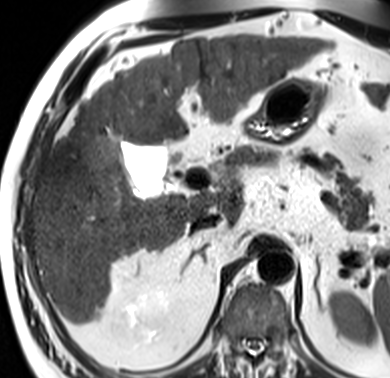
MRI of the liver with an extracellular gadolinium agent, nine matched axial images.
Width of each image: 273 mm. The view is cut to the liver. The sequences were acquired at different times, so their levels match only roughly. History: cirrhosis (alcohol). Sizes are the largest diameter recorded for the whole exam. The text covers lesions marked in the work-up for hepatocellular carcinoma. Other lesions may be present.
1. Single-shot T2 without fat suppression.
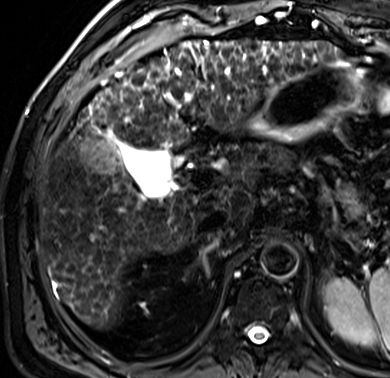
2. T2 with fat suppression. A lesion of 48 mm in segment 5 is slightly brighter than the liver on T2.
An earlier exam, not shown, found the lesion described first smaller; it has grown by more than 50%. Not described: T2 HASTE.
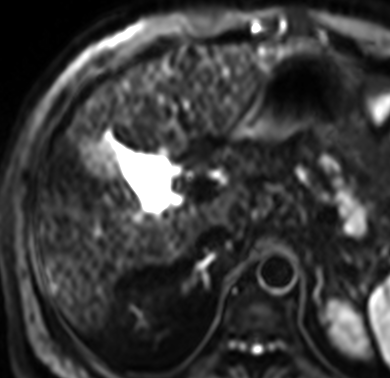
3. Diffusion-weighted, low b-value (b = 50).
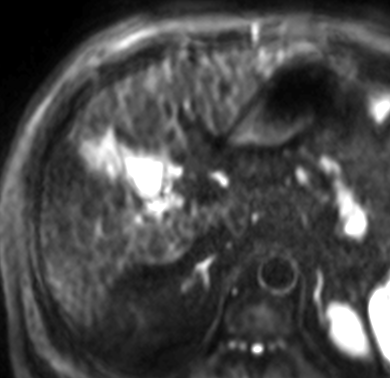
4. DWI at high b-value (b = 600 s/mm²). The lesion is much brighter than the liver on high b-value diffusion.
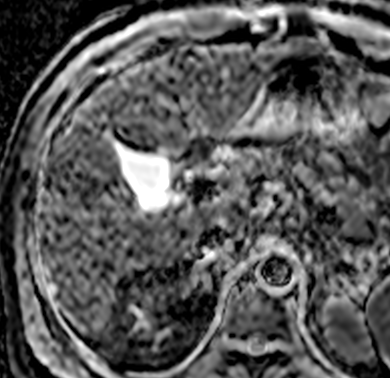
5. ADC map. The lesion cannot be told from the liver on the ADC map.
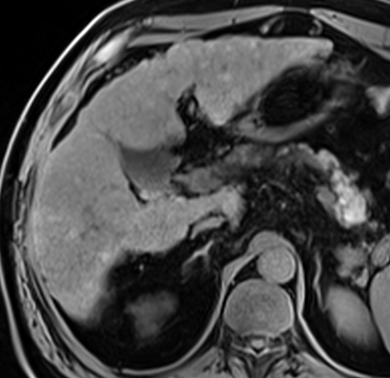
6. Unenhanced T1 fat-sat. The lesion cannot be told from the liver on pre-contrast T1.
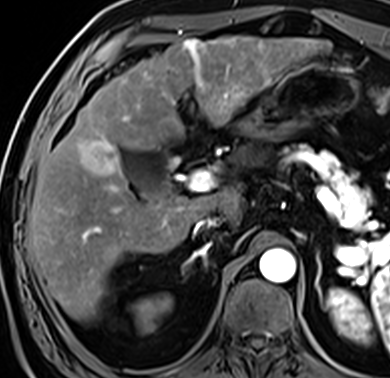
7. Fat-suppressed T1, arterial phase. The lesion shows arterial phase hyperenhancement.
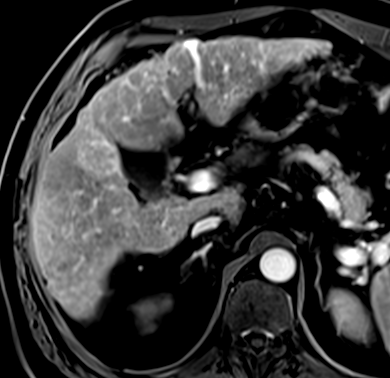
8. Portal venous phase T1 with fat suppression. The lesion is brighter than the liver in the portal venous phase and is bordered by an enhancing capsule.
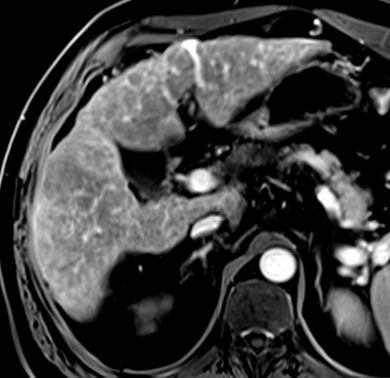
9. Delayed phase T1 with fat suppression. The lesion has nearly the same signal as the liver in the delayed phase and has an enhancing capsule.
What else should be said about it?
Washout was recorded for this lesion and is subtle at most on these images. It is cut away from its widest part on these views.
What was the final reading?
48 mm lesion in segment 5. LR-5 (definitely HCC). Tissue diagnosis: well differentiated HCC.